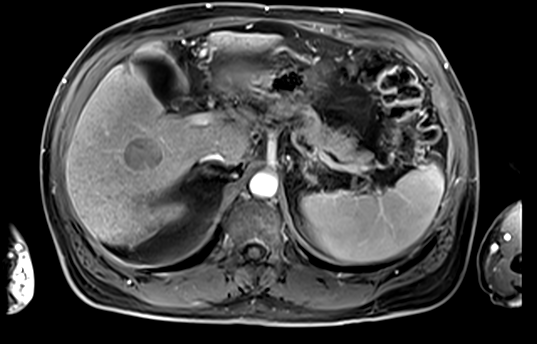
Liver MRI, axial image.
Delayed phase T1 with fat suppression.
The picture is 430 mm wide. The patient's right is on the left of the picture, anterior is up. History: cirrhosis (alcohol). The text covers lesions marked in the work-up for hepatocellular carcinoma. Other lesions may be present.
Reading: A 3.4 cm segment 5 observation is seen. It washes out in the delayed phase. The radiologist also recorded an enhancing capsule in the delayed phase.
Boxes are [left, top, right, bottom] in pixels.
Position of the observation: [124, 138, 162, 172].